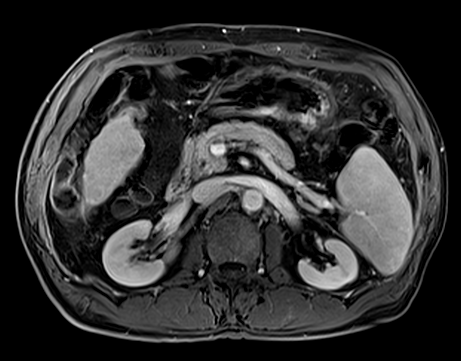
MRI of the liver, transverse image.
Fat-suppressed T1, delayed phase.
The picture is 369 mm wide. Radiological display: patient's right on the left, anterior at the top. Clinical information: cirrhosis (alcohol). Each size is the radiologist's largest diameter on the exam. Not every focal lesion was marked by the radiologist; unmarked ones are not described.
- Findings: This image shows a lesion of 23 mm in segment 6. It is darker than the liver in the delayed phase (washout). This slice passes off its center. The radiologist also recorded an enhancing capsule in the delayed phase.
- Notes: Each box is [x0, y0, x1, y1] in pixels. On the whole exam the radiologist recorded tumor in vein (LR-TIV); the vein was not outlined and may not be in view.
- Position: Position of the lesion: [90, 188, 102, 202].
- Impression: Recorded diagnosis: HCC.